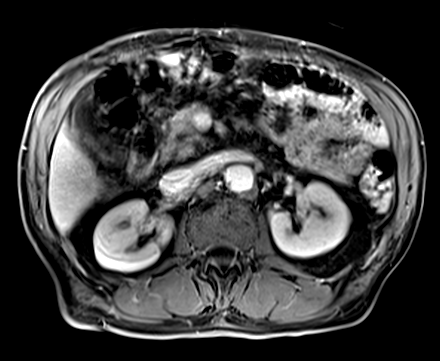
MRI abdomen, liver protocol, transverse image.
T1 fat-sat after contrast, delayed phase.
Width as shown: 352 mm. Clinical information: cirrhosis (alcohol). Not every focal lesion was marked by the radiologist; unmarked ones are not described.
{"findings": "There is a lesion of 30 mm in segment 5. It shows washout in the delayed phase and shows no capsule. This slice passes off its center.", "impression": "Reading of the full exam: LR-5, definitely HCC. HCC by imaging criteria."}